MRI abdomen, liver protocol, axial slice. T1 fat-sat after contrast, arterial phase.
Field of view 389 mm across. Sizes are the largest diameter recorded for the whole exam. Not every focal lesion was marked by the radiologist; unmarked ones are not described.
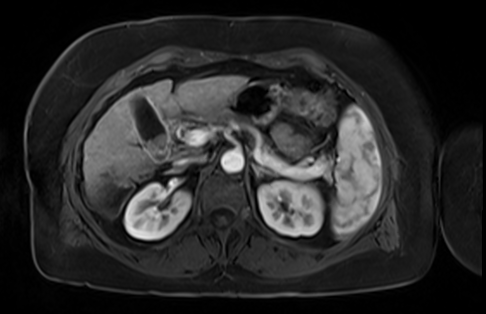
Description: A lesion of 1.3 cm in segment 5 is seen. It is hyperenhancing in the arterial phase.
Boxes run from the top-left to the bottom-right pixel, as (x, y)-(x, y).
Position of the lesion: (116, 105)-(129, 113). A second reader placed it within (114, 106)-(128, 112).
Summary: With all sequences, the radiologist's category is LI-RADS category LR-4 (probably HCC). Biopsy: well differentiated hepatocellular carcinoma.